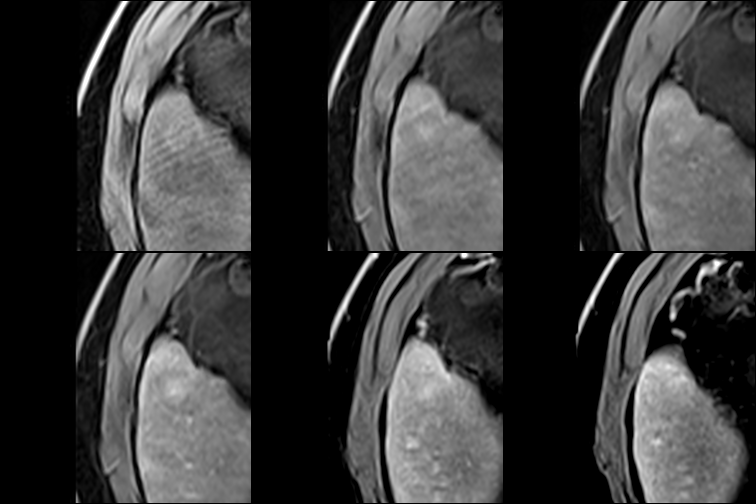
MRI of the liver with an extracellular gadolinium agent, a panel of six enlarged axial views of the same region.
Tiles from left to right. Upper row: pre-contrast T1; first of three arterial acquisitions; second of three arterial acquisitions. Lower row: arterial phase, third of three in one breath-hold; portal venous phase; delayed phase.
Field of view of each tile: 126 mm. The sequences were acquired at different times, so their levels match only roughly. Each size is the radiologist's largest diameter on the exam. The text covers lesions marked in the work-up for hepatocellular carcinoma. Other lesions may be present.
FINDINGS: An 18 mm segment 5 lesion is seen. It can be seen on pre-contrast T1. It is brighter than the liver in the arterial phase. It stays brighter than the liver in the portal venous phase (no washout) and has no enhancing capsule. It shows no washout in the delayed phase. These views pass off its widest part.
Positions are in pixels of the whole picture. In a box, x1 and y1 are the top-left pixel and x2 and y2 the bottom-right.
On the third arterial phase tile, the lesion lies within x1=164 y1=380 x2=187 y2=406.
IMPRESSION: 18 mm segment 5 lesion. Major LI-RADS features recorded: arterial phase hyperenhancement. LR-4 (probably HCC). The major features alone give LR-3; ancillary features allow a step up to LR-4. Recorded as a presumed dysplastic nodule; not diagnosed as HCC.